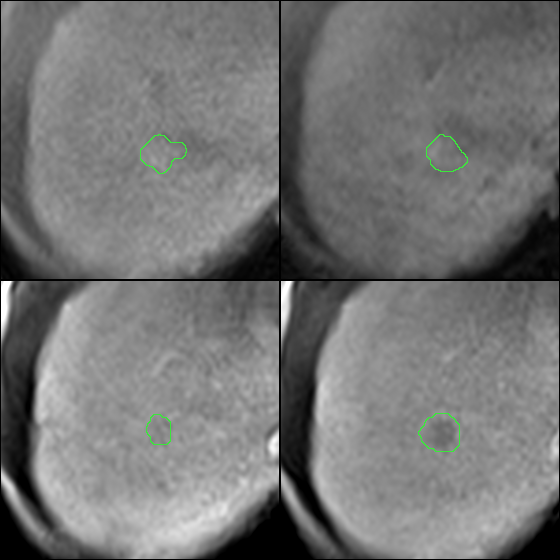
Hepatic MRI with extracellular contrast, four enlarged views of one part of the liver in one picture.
Top row, left to right: pre-contrast T1; arterial phase. Bottom row: portal venous phase; delayed phase.
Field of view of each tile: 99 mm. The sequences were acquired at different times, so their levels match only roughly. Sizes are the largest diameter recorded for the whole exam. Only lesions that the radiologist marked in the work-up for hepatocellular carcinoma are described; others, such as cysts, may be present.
Findings: This image shows a lesion of 1.5 cm in segment VII. It is about isointense to the liver on pre-contrast T1. It has nearly the same signal as the liver in the arterial phase. It has nearly the same signal as the liver in the portal venous phase. It washes out in the delayed phase. The radiologist also recorded an enhancing capsule in the delayed phase. Arterial phase hyperenhancement was recorded for this lesion but is not obvious on these views.
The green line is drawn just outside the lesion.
Impression: Lesion of 1.5 cm in segment VII. Major features: arterial phase hyperenhancement, washout and an enhancing capsule. LI-RADS LR-5. Biopsy showed moderately differentiated hepatocellular carcinoma.